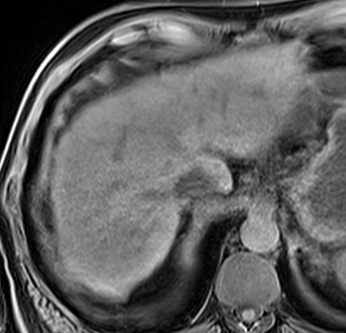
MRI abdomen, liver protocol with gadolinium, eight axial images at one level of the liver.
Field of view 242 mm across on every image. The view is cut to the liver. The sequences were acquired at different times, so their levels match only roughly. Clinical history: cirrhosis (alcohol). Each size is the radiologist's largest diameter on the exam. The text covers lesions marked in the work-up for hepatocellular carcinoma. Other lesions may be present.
1. Pre-contrast T1 with fat suppression.
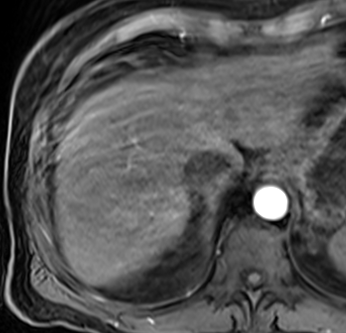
2. Arterial phase, first of three in one breath-hold.
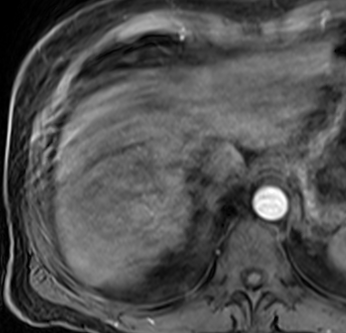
3. Second of three arterial acquisitions.
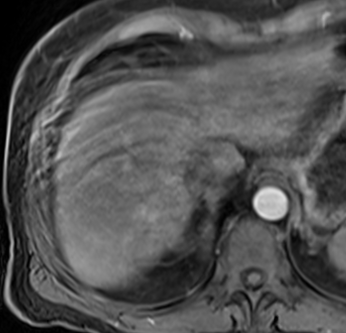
4. Arterial phase, third of three in one breath-hold.
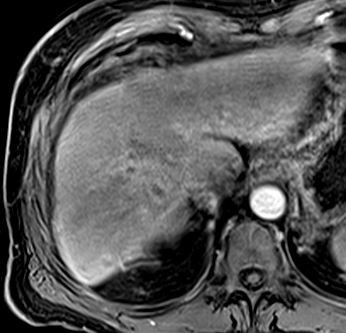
5. Portal venous phase T1 with fat suppression.
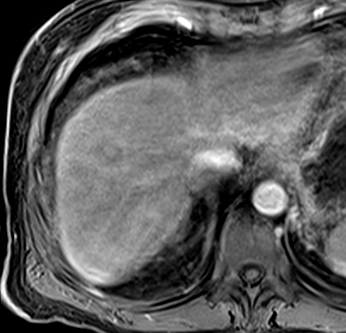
6. Delayed phase T1 with fat suppression.
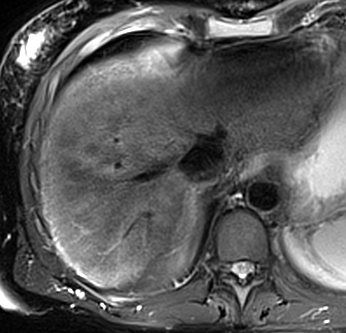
7. T2 fat-sat.
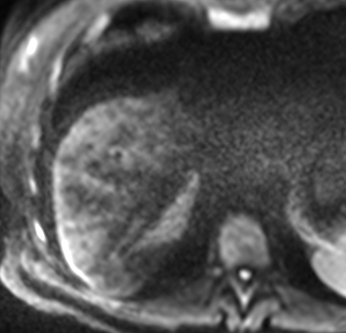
8. DWI at high b-value (b = 800).
Conclusion: No HCC was found on this exam.